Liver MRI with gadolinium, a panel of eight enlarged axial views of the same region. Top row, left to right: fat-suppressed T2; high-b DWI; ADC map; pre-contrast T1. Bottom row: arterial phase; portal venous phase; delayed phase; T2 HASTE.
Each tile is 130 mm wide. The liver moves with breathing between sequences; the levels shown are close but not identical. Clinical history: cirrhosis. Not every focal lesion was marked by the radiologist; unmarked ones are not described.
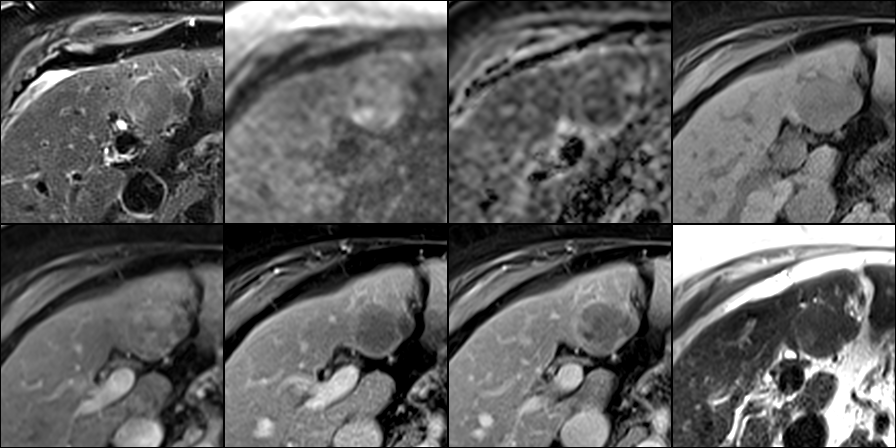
- Findings: This image shows a lesion of 44 mm in segment 4. It is about isointense to the liver on T2. It is brighter than the liver on high b-value diffusion. It is dark on the ADC map. It is hypointense on pre-contrast T1. It shows arterial phase hyperenhancement. It shows washout in the portal venous phase. It washes out in the delayed phase. The radiologist also recorded an enhancing capsule.
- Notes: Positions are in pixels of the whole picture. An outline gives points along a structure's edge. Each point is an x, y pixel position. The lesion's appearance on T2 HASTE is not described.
- Position: On the arterial phase tile, the outline of the lesion runs through 159,301 177,306 185,315 189,328 185,336 168,352 156,358 146,358 135,353 126,343 126,326 129,314 134,308. On the delayed phase tile, the outline of the lesion runs through 592,301 612,303 631,312 637,320 635,333 609,351 591,351 583,347 577,339 577,322 587,304.
- Impression: 44 mm lesion in segment 4. Major features: arterial phase hyperenhancement, washout and an enhancing capsule. Also recorded: fat in the lesion. LI-RADS category LR-5 (definitely HCC). HCC by imaging criteria.